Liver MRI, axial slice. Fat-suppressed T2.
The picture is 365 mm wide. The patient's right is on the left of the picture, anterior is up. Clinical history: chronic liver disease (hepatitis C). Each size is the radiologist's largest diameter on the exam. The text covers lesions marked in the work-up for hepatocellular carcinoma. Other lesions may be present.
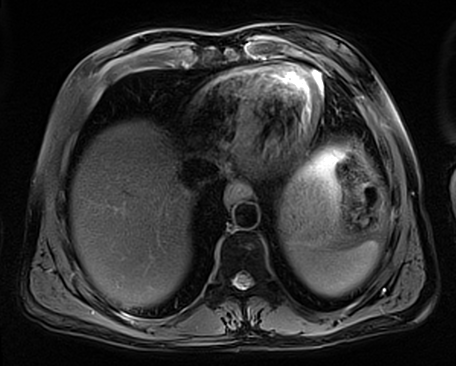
IMPRESSION: No HCC was found on this exam.
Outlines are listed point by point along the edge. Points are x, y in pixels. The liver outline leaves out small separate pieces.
The outline of the liver runs through 130,122 144,122 159,136 166,147 177,159 175,177 189,194 188,215 185,221 185,234 188,242 188,258 186,260 182,276 173,290 152,303 146,304 124,303 101,289 81,256 77,238 74,233 74,195 76,193 77,178 82,162 91,149 112,128 118,125 128,124.